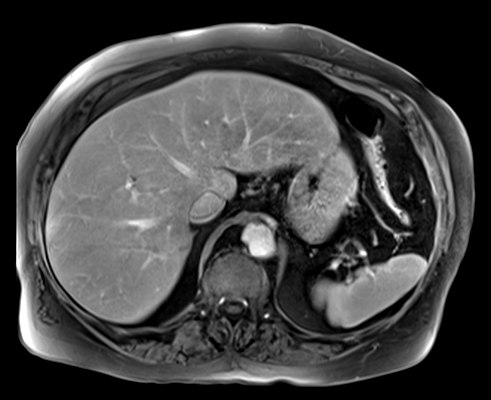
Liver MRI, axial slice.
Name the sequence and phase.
Fat-suppressed T1, delayed phase.
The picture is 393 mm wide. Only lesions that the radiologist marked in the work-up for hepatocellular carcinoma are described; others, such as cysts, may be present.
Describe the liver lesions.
There is a 13 mm segment 8 lesion. It washes out in the delayed phase and has an enhancing capsule. Lesion of 12 mm in segment 6. It shows washout in the delayed phase. It is cut away from its widest part here. An enhancing capsule in the delayed phase was recorded for this lesion.
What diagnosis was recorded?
Whole exam. The lesion in segment 8: LR-5, HCC by imaging. The lesion in segment 6: LR-5, HCC by imaging.